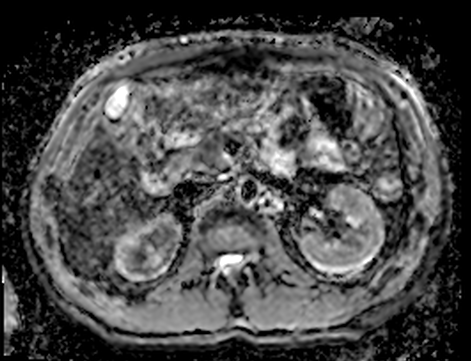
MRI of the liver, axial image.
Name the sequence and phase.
Apparent diffusion coefficient map.
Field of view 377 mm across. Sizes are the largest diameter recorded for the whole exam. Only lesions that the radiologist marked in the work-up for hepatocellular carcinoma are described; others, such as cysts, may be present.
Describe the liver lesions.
No HCC was found on this exam. No cirrhosis was recorded.